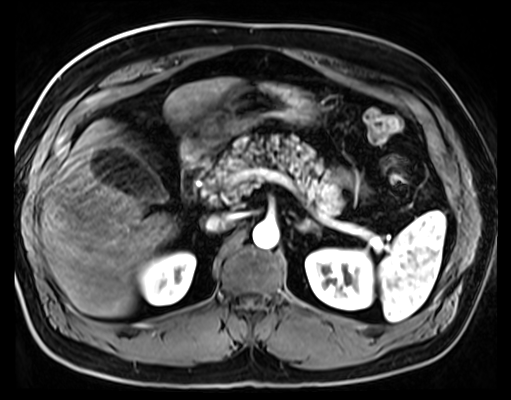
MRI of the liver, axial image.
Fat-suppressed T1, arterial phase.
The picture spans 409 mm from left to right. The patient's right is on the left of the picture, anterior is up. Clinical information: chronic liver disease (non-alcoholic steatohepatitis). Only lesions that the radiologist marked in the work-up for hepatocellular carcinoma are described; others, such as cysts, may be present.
Conclusion: No HCC was found on this exam.
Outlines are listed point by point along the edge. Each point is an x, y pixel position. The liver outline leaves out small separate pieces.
The outline of the liver runs through 106,119 109,119 113,123 118,135 99,146 92,153 89,166 92,177 98,184 109,190 124,197 142,202 144,205 139,213 140,219 163,215 172,221 172,226 156,248 145,256 135,267 131,279 131,305 125,311 114,315 95,315 87,312 73,298 57,274 48,254 46,219 48,204 54,188 83,137 96,123. Another part of it: 221,78 236,79 237,82 228,86 209,103 201,106 190,116 181,121 175,122 166,116 165,105 174,92 186,86 196,85.